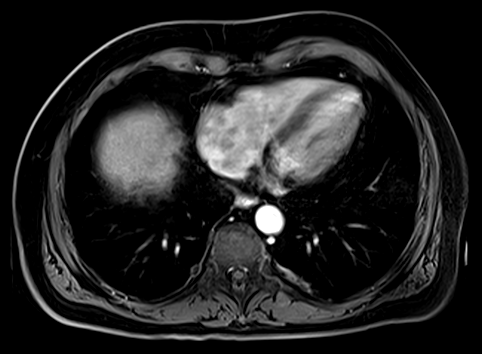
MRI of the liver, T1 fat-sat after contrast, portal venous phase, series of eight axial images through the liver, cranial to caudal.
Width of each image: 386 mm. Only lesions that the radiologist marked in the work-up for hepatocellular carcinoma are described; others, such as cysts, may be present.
(1/8)
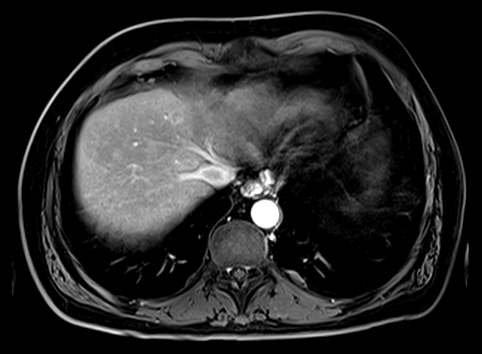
(2/8) A lesion of 9 mm in segment 8 shows no washout in the portal venous phase and shows no capsule. A 12 mm lesion in segment 4 is about isointense to the liver in the portal venous phase and has an enhancing capsule.
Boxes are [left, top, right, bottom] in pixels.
Bounding box of the lesion in segment 8: [114, 151, 121, 159]. Position of the lesion in segment 4: [169, 110, 183, 123].
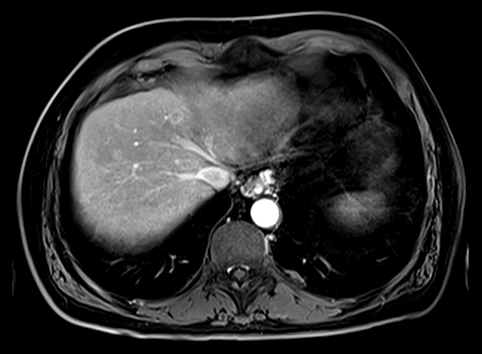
(3/8) The lesion in segment 8 is seen again. Position of the lesion in segment 8: [113, 150, 122, 159]. The lesion in segment 4 is seen again. Position of the lesion in segment 4: [169, 109, 181, 123].
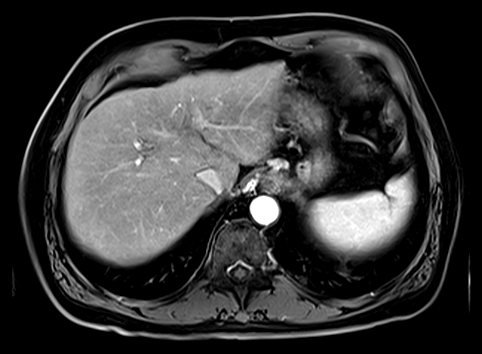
(4/8)
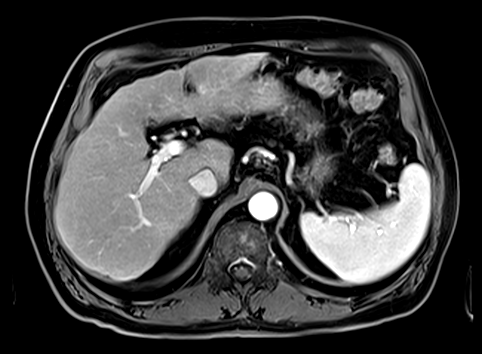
(5/8) A 10 mm lesion in segment 3 is brighter than the liver in the portal venous phase. Position of the lesion in segment 3: [199, 84, 205, 92].
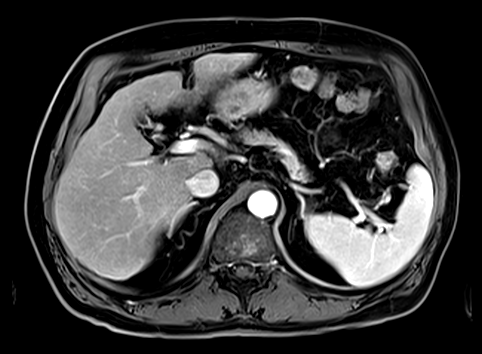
(6/8)
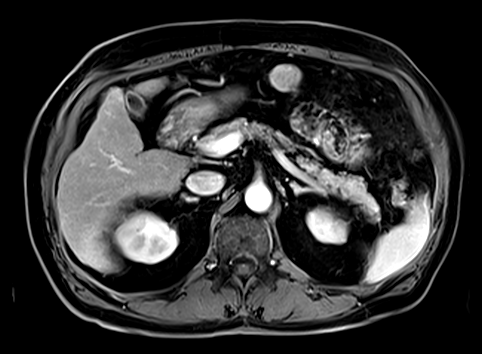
(7/8)
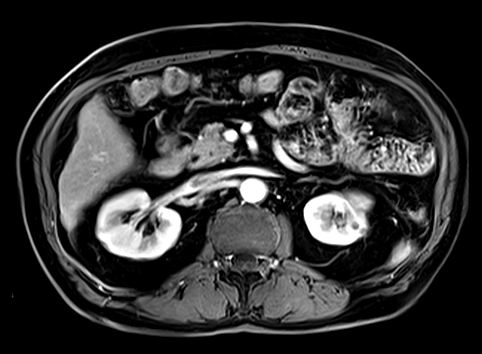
(8/8)
Marked on the whole exam (three): 9 mm lesion in segment 8, LR-3, presumed dysplastic nodule; 12 mm segment 4 lesion, LR-5, HCC by imaging; 10 mm segment 3 lesion, LR-5, HCC by imaging. Recorded pattern: multiple tumors; Barcelona criteria: early stage. The liver is cirrhotic. Background liver as recorded for the exam: extensive cirrhotic distortion, a nodular contour and varices as a sign of portal hypertension.